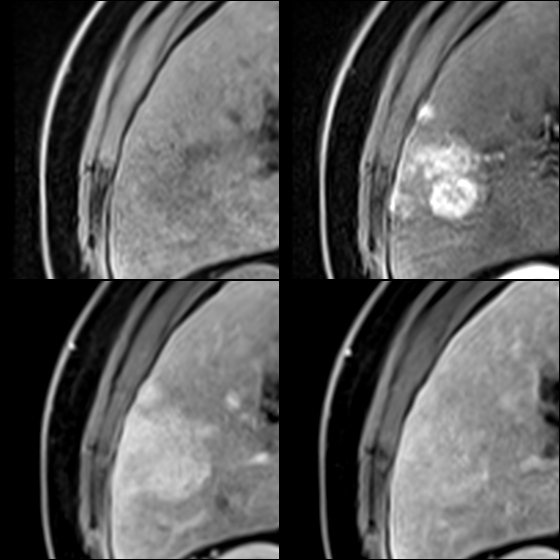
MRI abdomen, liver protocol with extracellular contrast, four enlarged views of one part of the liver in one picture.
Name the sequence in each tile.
Top row, left to right: pre-contrast T1; arterial phase. Bottom row: portal venous phase; delayed phase.
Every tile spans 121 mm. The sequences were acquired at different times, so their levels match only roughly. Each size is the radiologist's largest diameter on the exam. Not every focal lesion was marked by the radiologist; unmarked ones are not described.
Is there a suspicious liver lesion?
There is a lesion of 6.3 cm in segments 5, 6, 7 and 8. It enhances more than the liver in the arterial phase. It remains hyperintense to the liver in the portal venous phase without washout and has no enhancing capsule. It remains hyperintense to the liver in the delayed phase without washout. It is not visible on pre-contrast T1.
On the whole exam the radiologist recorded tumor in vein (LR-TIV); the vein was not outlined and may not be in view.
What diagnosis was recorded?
6.3 cm lesion in segments 5, 6, 7 and 8. Further features on the exam: mosaic architecture. Biopsy showed hepatocellular carcinoma.